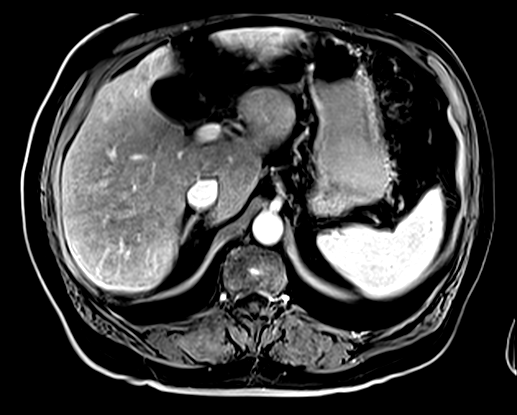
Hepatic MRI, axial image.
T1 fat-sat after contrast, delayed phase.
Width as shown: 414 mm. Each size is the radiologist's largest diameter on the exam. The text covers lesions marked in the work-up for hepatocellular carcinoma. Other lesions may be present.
- Findings: A 12 mm segment III lesion is seen. It is darker than the liver in the delayed phase (washout).
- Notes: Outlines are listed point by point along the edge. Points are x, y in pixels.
- Position: The outline of the lesion runs through 274,41 278,41 280,43 281,51 279,53 274,48.
- Impression: With all sequences, the radiologist's category is LI-RADS category LR-5 (definitely HCC). HCC by imaging criteria.